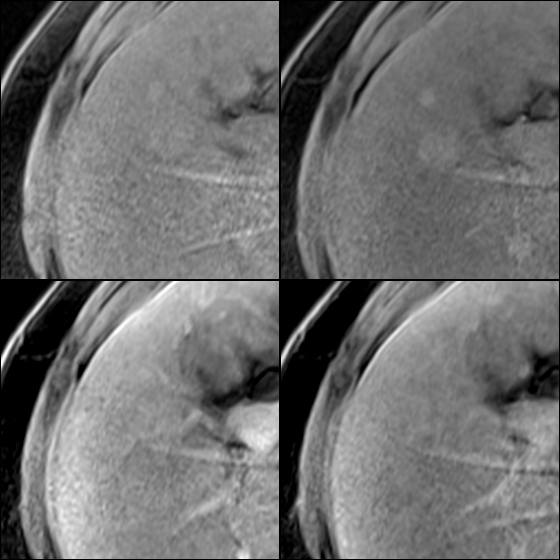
Hepatic MRI with extracellular contrast, four enlarged views of one part of the liver in one picture.
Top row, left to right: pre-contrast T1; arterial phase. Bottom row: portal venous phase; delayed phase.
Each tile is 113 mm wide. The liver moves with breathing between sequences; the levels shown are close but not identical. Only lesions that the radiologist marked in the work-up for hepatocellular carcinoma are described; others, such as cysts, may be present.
- Findings: An observation in segment 8 is seen. It has nearly the same signal as the liver on pre-contrast T1. It enhances more than the liver in the arterial phase. It is about isointense to the liver in the portal venous phase. It is partly darker than the liver in the delayed phase (subtle washout). An enhancing capsule was recorded for this lesion.
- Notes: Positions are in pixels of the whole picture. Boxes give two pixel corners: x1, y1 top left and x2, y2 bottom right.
- Position: Position of the observation in segment 8 on the pre-contrast T1 tile: x1=135 y1=132 x2=182 y2=184.
- Impression: Observation in segment 8. Major features: arterial phase hyperenhancement, washout and an enhancing capsule. LI-RADS LR-5. Diagnosed as hepatocellular carcinoma on imaging. A further observation of 11 mm in segment 6 is also in view (LR-3, presumed dysplastic nodule). A further observation in segment 5 is also in view (LR-3, presumed dysplastic nodule).